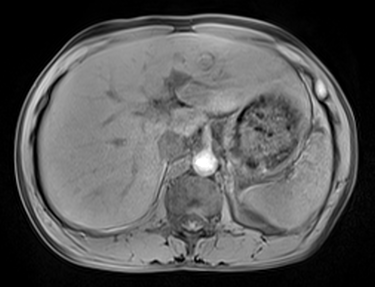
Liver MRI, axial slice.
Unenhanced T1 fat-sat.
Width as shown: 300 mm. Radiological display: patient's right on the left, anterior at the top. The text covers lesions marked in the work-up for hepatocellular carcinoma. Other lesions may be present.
Reading: There is a 12 mm segment II lesion. It is hypointense on pre-contrast T1. An 18 mm segment II lesion is seen. It has nearly the same signal as the liver on pre-contrast T1.
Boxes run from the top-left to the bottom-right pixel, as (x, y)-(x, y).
Position of the 12 mm lesion in segment II: (175, 53)-(183, 61). The 18 mm lesion in segment II lies within (197, 53)-(214, 70).